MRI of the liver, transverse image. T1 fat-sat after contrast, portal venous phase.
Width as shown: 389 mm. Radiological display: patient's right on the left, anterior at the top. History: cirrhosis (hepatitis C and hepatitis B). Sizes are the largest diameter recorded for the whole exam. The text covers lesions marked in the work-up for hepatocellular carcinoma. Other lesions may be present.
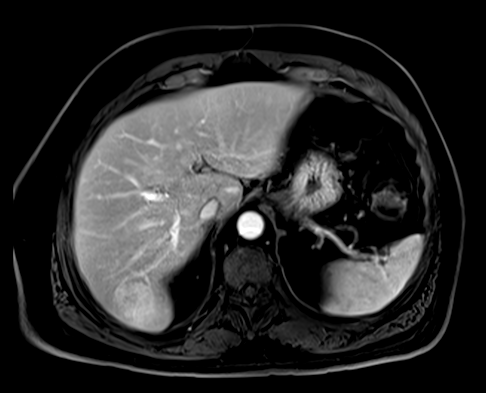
{"findings": "There is a 5.0 cm mass in segments 6 and 7. It remains hyperintense to the liver in the portal venous phase without washout. It is cut away from its widest part here. The radiologist also recorded an enhancing capsule in the portal venous phase. There is a 1.4 cm nodule in segment 1. It stays brighter than the liver in the portal venous phase (no washout) and shows no capsule. It is cut away from its widest part here."}